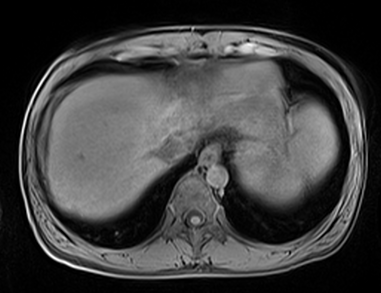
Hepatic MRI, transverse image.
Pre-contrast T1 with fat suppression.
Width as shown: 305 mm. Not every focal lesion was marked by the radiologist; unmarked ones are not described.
This patient had no HCC. Known cirrhosis.